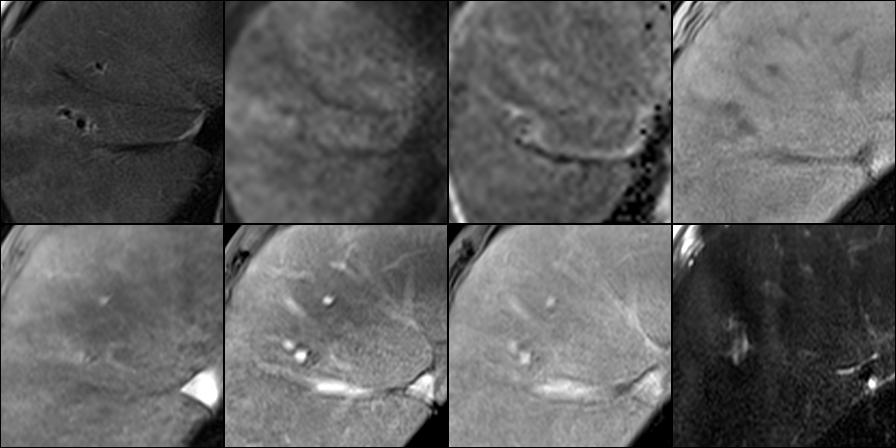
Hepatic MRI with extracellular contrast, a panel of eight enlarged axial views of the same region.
Tiles from left to right. Upper row: fat-suppressed T2; high-b DWI; ADC map; pre-contrast T1. Lower row: arterial phase; portal venous phase; delayed phase; T2 HASTE.
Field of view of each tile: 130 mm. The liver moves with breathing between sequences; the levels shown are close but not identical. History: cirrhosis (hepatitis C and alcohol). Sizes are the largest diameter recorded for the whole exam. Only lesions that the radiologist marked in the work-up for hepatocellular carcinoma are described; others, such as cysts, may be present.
No HCC was found on this exam.